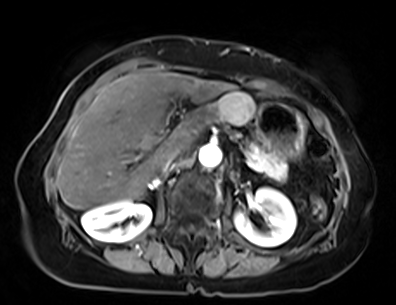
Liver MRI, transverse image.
Arterial phase T1 with fat suppression.
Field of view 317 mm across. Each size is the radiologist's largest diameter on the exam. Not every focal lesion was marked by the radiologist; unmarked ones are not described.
- Findings: This image shows a mass of 32 mm in the liver. It enhances more than the liver in the arterial phase.
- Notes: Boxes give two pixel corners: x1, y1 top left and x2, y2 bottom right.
- Position: Bounding box of the mass: x1=219 y1=92 x2=254 y2=125.